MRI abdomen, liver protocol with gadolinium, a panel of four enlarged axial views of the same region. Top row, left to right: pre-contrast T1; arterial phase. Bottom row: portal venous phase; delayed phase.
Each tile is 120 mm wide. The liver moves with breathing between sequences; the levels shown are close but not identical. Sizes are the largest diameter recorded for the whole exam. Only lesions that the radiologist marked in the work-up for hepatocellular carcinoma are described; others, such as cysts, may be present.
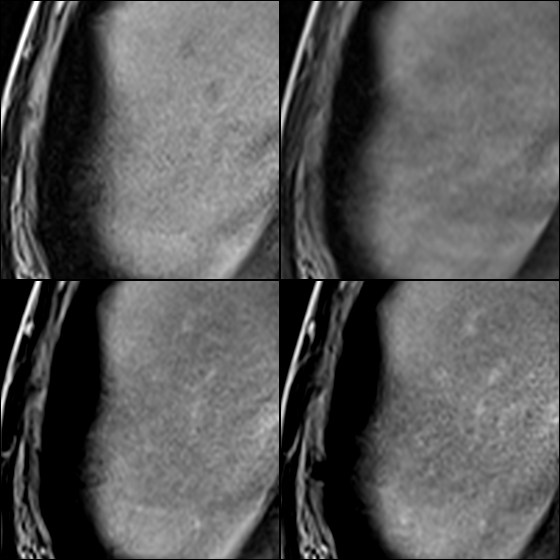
- Impression: This patient had no HCC. The liver is cirrhotic.